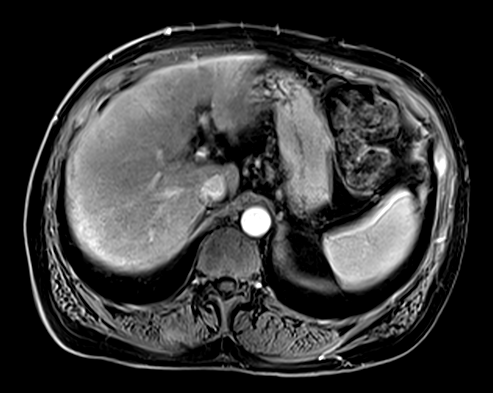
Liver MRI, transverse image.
T1 fat-sat after contrast, delayed phase.
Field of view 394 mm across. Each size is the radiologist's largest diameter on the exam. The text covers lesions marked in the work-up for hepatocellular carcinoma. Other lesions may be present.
This image shows a lesion of 3.5 cm in segment VIII. It is brighter than the liver in the delayed phase and shows no capsule. Washout in the delayed phase was recorded for this lesion but is not obvious on this image.
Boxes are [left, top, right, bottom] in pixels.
Position of the lesion: [91, 116, 118, 151]. With all sequences, the radiologist's category is LR-5, definitely HCC. Tissue diagnosis: well differentiated HCC.